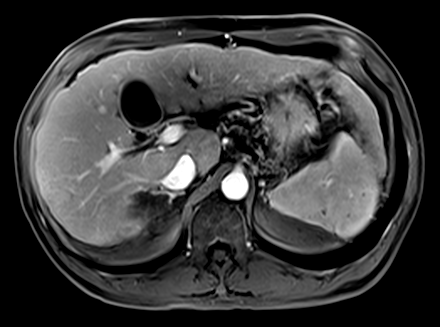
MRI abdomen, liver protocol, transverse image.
Fat-suppressed T1, portal venous phase.
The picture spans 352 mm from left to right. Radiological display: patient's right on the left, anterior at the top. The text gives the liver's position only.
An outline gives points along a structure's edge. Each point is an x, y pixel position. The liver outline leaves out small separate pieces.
The outline of the liver runs through (149, 48) (204, 48) (207, 50) (220, 50) (222, 52) (230, 53) (316, 55) (323, 64) (195, 108) (194, 109) (199, 118) (212, 124) (216, 132) (216, 149) (212, 155) (209, 165) (194, 180) (179, 191) (177, 197) (172, 203) (165, 210) (160, 212) (146, 229) (133, 236) (126, 244) (122, 246) (107, 246) (102, 242) (91, 242) (78, 236) (66, 224) (64, 224) (64, 222) (55, 213) (37, 177) (34, 160) (35, 130) (37, 128) (37, 123) (40, 120) (42, 111) (47, 108) (47, 104) (57, 89) (66, 82) (71, 75) (81, 72) (106, 57) (116, 57) (118, 55) (125, 55) (138, 50) (147, 50). A separate part of the liver in this plane: (334, 70) (358, 85) (368, 97) (370, 106) (379, 124) (382, 143) (384, 145) (385, 158) (387, 160) (387, 166) (383, 175) (380, 175) (375, 170) (369, 154) (368, 145) (363, 136) (363, 131) (358, 121) (349, 111) (343, 93) (334, 75).